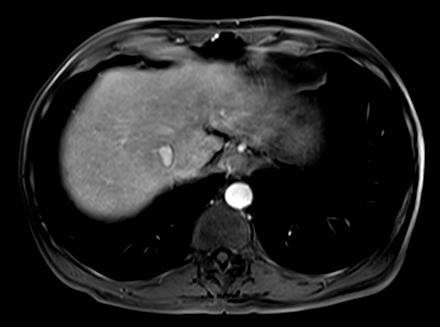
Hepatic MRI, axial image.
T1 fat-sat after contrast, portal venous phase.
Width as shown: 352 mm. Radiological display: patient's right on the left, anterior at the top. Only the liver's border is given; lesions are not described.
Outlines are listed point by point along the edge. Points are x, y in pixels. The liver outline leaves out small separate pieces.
Liver outline: 198,59 241,59 253,69 273,74 279,80 285,96 285,116 281,129 267,135 244,138 242,140 222,140 212,148 212,152 198,177 165,185 159,191 155,200 139,214 131,217 94,217 89,215 77,198 77,195 69,187 62,171 62,161 60,159 60,147 64,138 65,129 69,124 74,111 79,106 79,102 86,94 89,86 97,78 102,69 114,69 116,67 150,67 152,65 179,65.